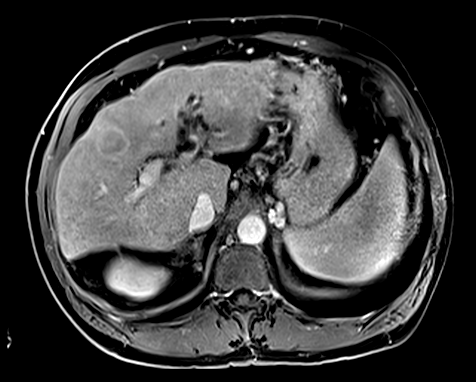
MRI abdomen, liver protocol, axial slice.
Delayed phase T1 with fat suppression.
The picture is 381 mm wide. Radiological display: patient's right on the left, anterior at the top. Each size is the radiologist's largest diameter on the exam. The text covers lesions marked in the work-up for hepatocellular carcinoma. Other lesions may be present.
FINDINGS: This image shows a 28 mm lesion in segment 8. It has nearly the same signal as the liver in the delayed phase and is bordered by an enhancing capsule.
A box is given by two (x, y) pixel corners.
The lesion lies within (96, 126)-(128, 156).
Impression: With all sequences, the radiologist's category is LR-5, definitely HCC. Diagnosed as hepatocellular carcinoma on imaging.